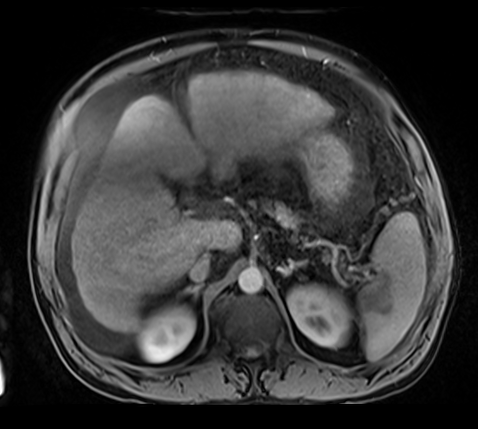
Liver MRI, transverse image.
Fat-suppressed T1, arterial phase.
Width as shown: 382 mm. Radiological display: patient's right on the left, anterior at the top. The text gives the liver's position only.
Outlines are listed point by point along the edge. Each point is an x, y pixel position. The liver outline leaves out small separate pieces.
The liver's border passes through (222, 74) (252, 75) (284, 84) (321, 102) (329, 109) (329, 115) (318, 124) (266, 148) (235, 149) (223, 155) (212, 151) (190, 175) (180, 175) (166, 169) (158, 169) (155, 172) (156, 179) (167, 198) (169, 211) (173, 214) (173, 221) (176, 224) (184, 222) (228, 223) (237, 231) (237, 243) (232, 247) (204, 245) (194, 254) (186, 268) (175, 279) (162, 285) (149, 287) (137, 297) (134, 302) (132, 327) (118, 327) (109, 324) (93, 311) (85, 299) (78, 271) (76, 234) (85, 217) (100, 172) (115, 138) (133, 106) (145, 98) (156, 97) (172, 113) (191, 145) (202, 150) (208, 150) (203, 144) (199, 144) (200, 132) (190, 96) (190, 83) (194, 77).